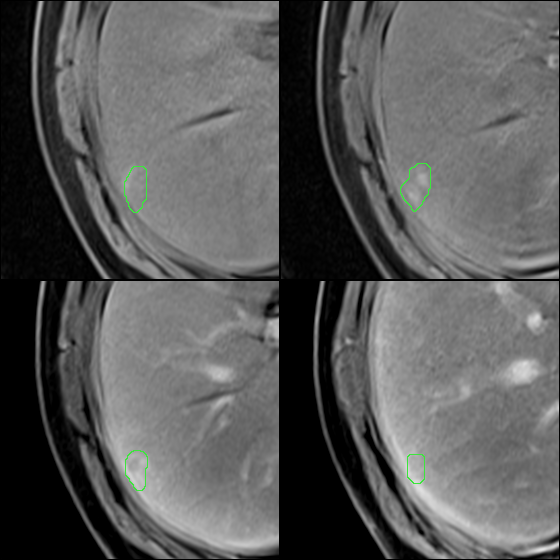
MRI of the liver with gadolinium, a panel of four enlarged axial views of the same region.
Top row, left to right: pre-contrast T1; arterial phase. Bottom row: portal venous phase; delayed phase.
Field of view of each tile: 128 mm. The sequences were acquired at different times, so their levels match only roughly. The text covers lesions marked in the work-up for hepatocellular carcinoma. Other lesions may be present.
Reading: There is a 19 mm segment 7 lesion. It has nearly the same signal as the liver on pre-contrast T1. It enhances more than the liver in the arterial phase. It has nearly the same signal as the liver in the portal venous phase and is bordered by an enhancing capsule. It is about isointense to the liver in the delayed phase. Washout in the portal venous phase was recorded for this lesion and is subtle at most on these views.
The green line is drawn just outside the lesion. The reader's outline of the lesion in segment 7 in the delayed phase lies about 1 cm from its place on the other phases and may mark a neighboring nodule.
IMPRESSION: 19 mm lesion in segment 7. Major features: arterial phase hyperenhancement, washout and an enhancing capsule. LR-5 (definitely HCC). Biopsy: well differentiated hepatocellular carcinoma.